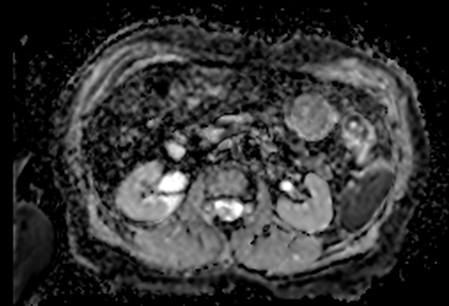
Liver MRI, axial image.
ADC map.
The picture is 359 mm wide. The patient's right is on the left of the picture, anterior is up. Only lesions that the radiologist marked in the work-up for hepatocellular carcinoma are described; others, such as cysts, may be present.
Description: There is a lesion of 1.4 cm in segment 4. It can be seen on the ADC map.
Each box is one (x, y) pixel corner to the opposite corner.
Bounding box of the lesion: (155, 79) to (168, 98).
Conclusion: Reading of the full exam: LR-5 (definitely HCC). Tissue diagnosis: well differentiated HCC.